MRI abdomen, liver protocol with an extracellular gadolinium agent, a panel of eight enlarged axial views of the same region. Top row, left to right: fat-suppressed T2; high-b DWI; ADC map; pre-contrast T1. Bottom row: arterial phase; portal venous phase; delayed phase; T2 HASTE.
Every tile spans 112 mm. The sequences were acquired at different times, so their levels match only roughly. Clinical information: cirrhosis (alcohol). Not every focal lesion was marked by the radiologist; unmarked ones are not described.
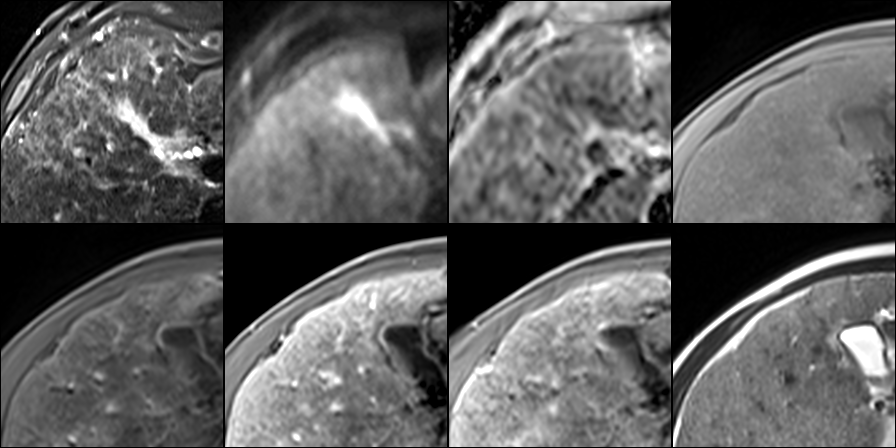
IMPRESSION: No HCC was found on this exam.